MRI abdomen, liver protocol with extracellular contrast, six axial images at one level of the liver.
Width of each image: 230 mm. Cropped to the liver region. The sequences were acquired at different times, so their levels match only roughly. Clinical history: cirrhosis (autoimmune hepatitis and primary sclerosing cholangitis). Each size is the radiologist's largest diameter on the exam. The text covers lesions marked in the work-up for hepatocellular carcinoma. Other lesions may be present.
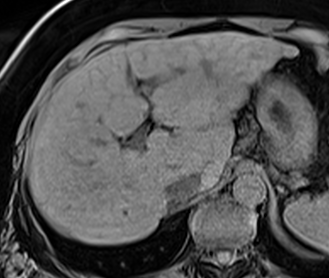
(1/6) Fat-suppressed T1 before contrast.
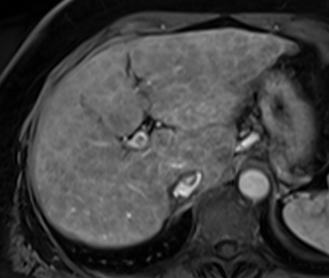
(2/6) T1 fat-sat, early after contrast.
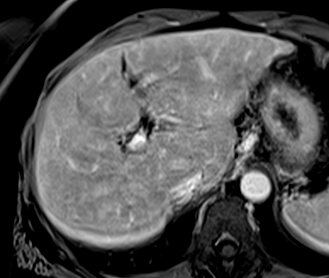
(3/6) Fat-suppressed T1, portal venous phase.
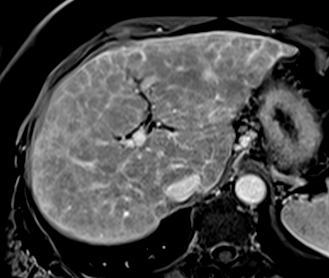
(4/6) T1 fat-sat after contrast, delayed phase.
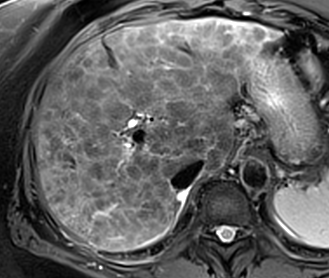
(5/6) T2 with fat suppression.
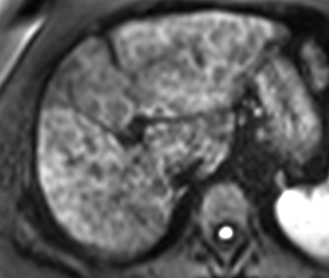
(6/6) DWI at high b-value, b800.
Conclusion: No hepatocellular carcinoma was diagnosed in this patient.